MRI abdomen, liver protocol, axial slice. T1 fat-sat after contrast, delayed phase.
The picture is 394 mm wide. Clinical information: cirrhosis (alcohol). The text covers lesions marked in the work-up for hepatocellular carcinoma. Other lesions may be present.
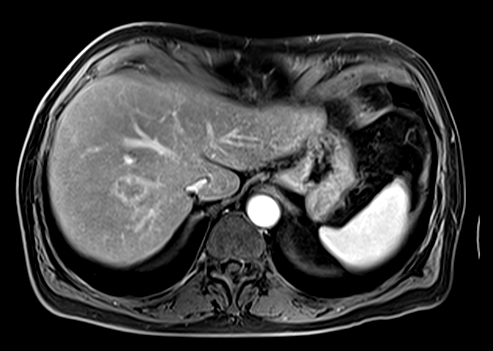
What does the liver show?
This image shows a lesion of 30 mm in segment VII. It is partly darker than the liver in the delayed phase (subtle washout) and has an enhancing capsule.
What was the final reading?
Reading of the full exam: LI-RADS LR-5. Biopsy showed poorly differentiated hepatocellular carcinoma.